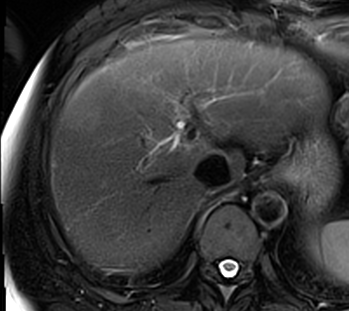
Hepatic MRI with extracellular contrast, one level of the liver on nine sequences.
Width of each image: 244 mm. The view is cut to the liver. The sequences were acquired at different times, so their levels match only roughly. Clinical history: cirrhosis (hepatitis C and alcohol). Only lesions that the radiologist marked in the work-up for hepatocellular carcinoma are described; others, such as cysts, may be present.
1. T2 with fat suppression. A 35 mm segment 8 lesion is mildly hyperintense on T2.
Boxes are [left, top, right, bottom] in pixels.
The 35 mm lesion in segment 8 lies within [62, 98, 99, 131].
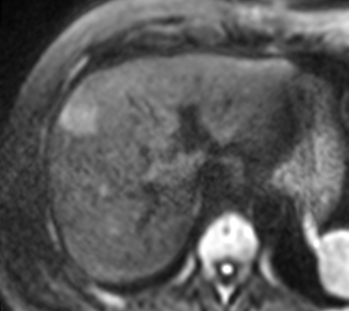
2. Diffusion-weighted, high b-value, b800. The 35 mm lesion in segment 8 has high signal on high b-value diffusion. The 35 mm lesion in segment 8 lies within [60, 104, 100, 135].
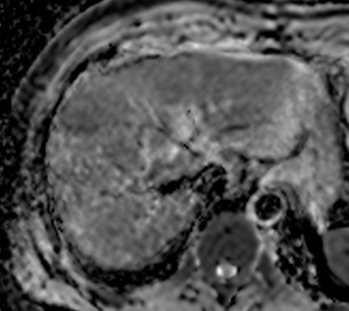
3. Apparent diffusion coefficient map. The 35 mm lesion in segment 8 is visible on the ADC map. Position of the 35 mm lesion in segment 8: [58, 97, 98, 134].
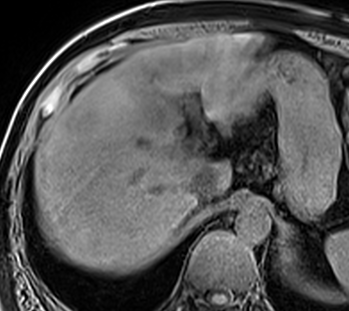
4. Pre-contrast T1 with fat suppression. The 35 mm lesion in segment 8 has nearly the same signal as the liver on pre-contrast T1. Position of the 35 mm lesion in segment 8: [66, 103, 100, 136].
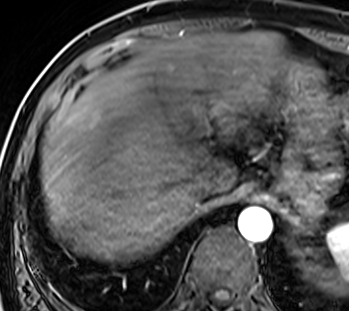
5. Arterial phase, first of three in one breath-hold.
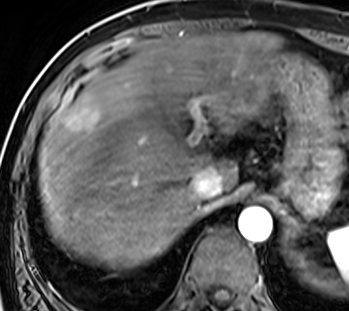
6. Arterial phase, second of three in one breath-hold.
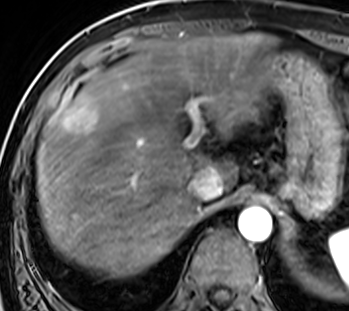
7. Third of three arterial acquisitions. The 35 mm lesion in segment 8 is hyperenhancing in the arterial phase. The 35 mm lesion in segment 8 lies within [63, 94, 98, 134].
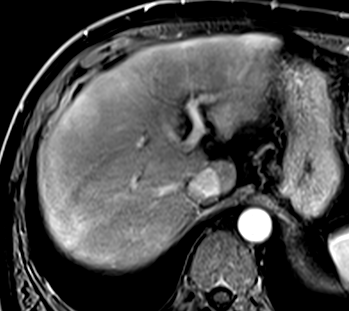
8. Portal venous phase T1 with fat suppression. The 35 mm lesion in segment 8 is brighter than the liver in the portal venous phase and has no enhancing capsule. The 35 mm lesion in segment 8 lies within [58, 95, 98, 129].
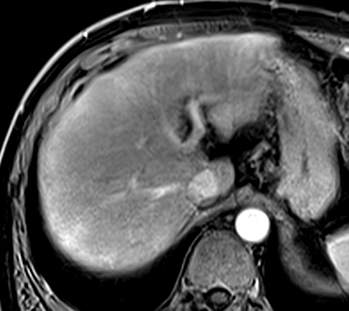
9. Fat-suppressed T1, delayed phase. The 35 mm lesion in segment 8 is brighter than the liver in the delayed phase. Bounding box of the 35 mm lesion in segment 8: [62, 103, 90, 136].
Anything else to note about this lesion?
The radiologist also recorded washout, which is hard to see on these images.
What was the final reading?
Lesion of 35 mm in segment 8. Major LI-RADS features recorded: arterial phase hyperenhancement and washout. Further features on the exam: fat in the lesion. LR-5, definitely HCC. Biopsy: well differentiated hepatocellular carcinoma. A further 9 mm segment 8 lesion is also in view (LR-4, presumed dysplastic nodule).